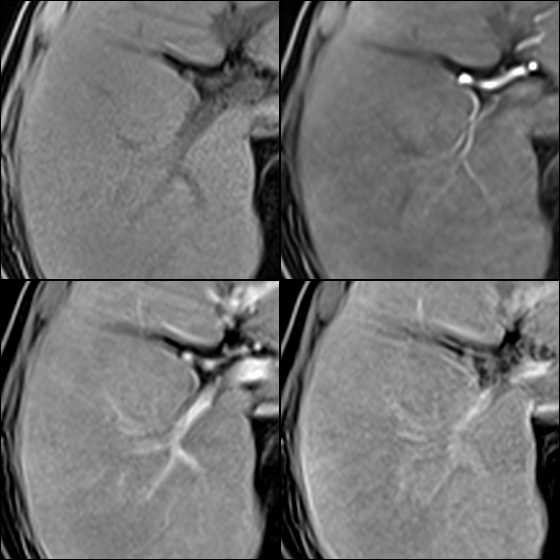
MRI abdomen, liver protocol with an extracellular gadolinium agent, four enlarged views of one part of the liver in one picture.
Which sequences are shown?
Tiles from left to right. Upper row: pre-contrast T1; arterial phase. Lower row: portal venous phase; delayed phase.
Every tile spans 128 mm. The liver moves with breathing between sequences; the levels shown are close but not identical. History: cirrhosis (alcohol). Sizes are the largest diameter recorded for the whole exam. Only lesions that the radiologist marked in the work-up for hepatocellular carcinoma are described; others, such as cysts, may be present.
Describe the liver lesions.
No hepatocellular carcinoma was diagnosed in this patient.